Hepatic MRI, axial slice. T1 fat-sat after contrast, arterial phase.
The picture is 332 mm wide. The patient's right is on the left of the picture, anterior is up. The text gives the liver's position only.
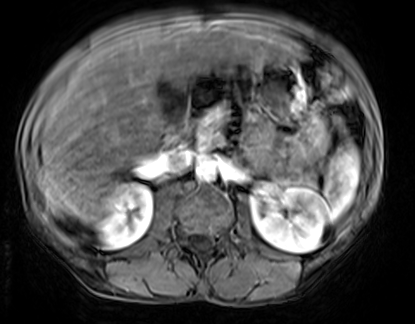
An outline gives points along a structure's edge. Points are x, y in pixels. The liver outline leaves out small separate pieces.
The outline of the liver runs through (215, 34) (247, 36) (278, 45) (297, 54) (281, 59) (254, 63) (227, 61) (199, 67) (184, 67) (174, 74) (169, 74) (159, 79) (151, 93) (150, 101) (154, 115) (162, 129) (154, 134) (154, 138) (150, 143) (140, 145) (107, 169) (99, 186) (98, 197) (89, 209) (82, 211) (78, 207) (74, 206) (59, 190) (51, 173) (46, 153) (46, 134) (52, 119) (81, 78) (97, 63) (125, 49) (163, 38) (191, 35) (202, 39).